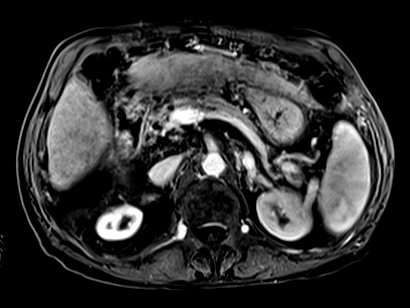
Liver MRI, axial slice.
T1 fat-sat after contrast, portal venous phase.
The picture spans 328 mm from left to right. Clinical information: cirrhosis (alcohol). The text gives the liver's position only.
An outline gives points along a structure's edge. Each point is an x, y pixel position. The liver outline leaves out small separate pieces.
The outline of the liver runs through (77, 77) (80, 77) (90, 94) (104, 111) (105, 117) (113, 129) (113, 134) (118, 146) (116, 157) (113, 160) (98, 168) (96, 171) (83, 175) (73, 184) (64, 189) (56, 186) (51, 178) (50, 145) (48, 143) (48, 135) (60, 103) (72, 80). A separate part of the liver in this plane: (171, 55) (189, 55) (197, 58) (202, 56) (212, 56) (237, 65) (256, 66) (300, 89) (316, 104) (308, 103) (296, 95) (288, 94) (271, 86) (264, 86) (250, 80) (243, 79) (196, 83) (185, 82) (165, 86) (163, 88) (141, 88) (134, 82) (130, 70) (137, 63) (147, 59).